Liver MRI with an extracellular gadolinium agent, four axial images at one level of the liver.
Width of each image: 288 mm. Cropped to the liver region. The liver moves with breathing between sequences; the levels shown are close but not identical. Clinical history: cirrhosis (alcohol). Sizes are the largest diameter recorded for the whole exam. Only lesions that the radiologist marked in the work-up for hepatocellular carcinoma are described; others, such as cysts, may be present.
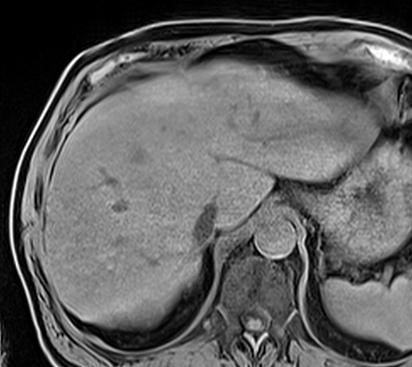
(1/4) Unenhanced T1 fat-sat.
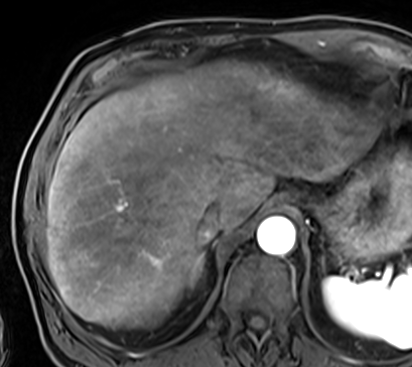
(2/4) Fat-suppressed T1, arterial phase.
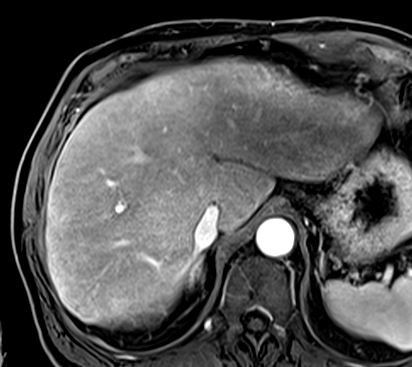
(3/4) Fat-suppressed T1, portal venous phase.
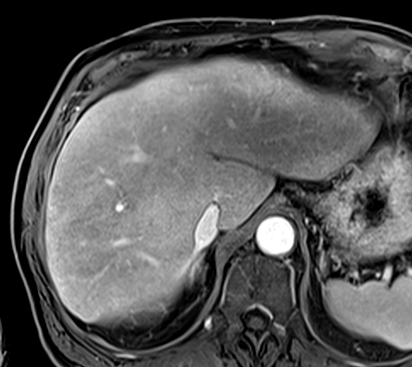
(4/4) T1 fat-sat after contrast, delayed phase.
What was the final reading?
No hepatocellular carcinoma was diagnosed in this patient.